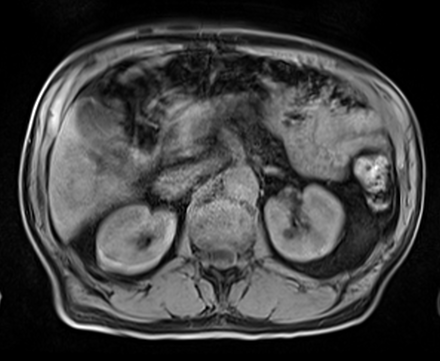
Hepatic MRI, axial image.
Pre-contrast T1 with fat suppression.
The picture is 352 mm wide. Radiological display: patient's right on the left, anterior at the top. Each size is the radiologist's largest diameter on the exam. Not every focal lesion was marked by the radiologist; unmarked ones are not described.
A 30 mm segment 5 lesion is seen. It has nearly the same signal as the liver on pre-contrast T1. This slice passes off its center. Reading of the full exam: LR-5, definitely HCC. Diagnosed as hepatocellular carcinoma on imaging.